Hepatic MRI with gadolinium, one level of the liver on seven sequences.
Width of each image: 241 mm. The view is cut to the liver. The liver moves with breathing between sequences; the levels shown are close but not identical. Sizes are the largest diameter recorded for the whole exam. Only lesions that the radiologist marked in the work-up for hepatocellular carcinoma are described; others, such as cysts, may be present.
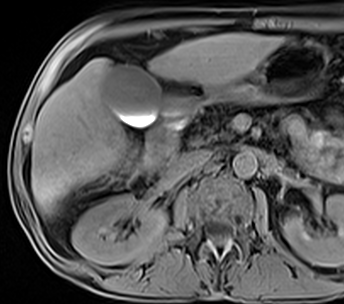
1. Unenhanced T1 fat-sat. A 1.5 cm nodule in segment V has low signal on pre-contrast T1.
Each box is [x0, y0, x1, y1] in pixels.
Bounding box of the nodule: [104, 132, 117, 144].
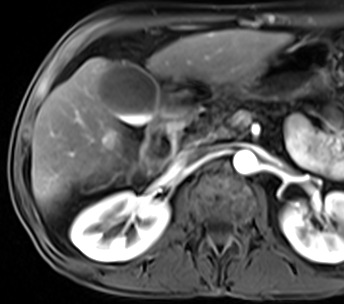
2. Fat-suppressed T1, arterial phase. The nodule enhances more than the liver in the arterial phase. Bounding box of the nodule: [102, 132, 116, 148].
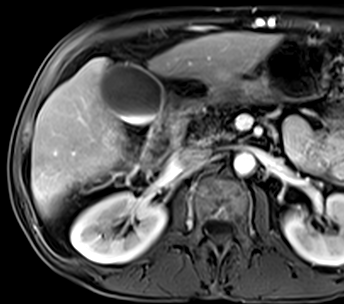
3. T1 fat-sat after contrast, portal venous phase. The nodule shows no washout in the portal venous phase and has no enhancing capsule. Position of the nodule: [104, 132, 115, 148].
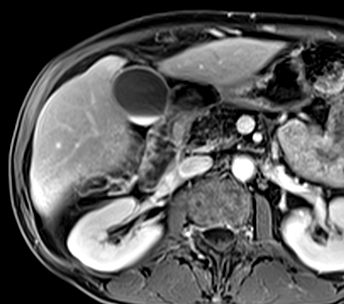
4. T1 fat-sat after contrast, delayed phase. The nodule is about isointense to the liver in the delayed phase. Position of the nodule: [114, 130, 124, 142].
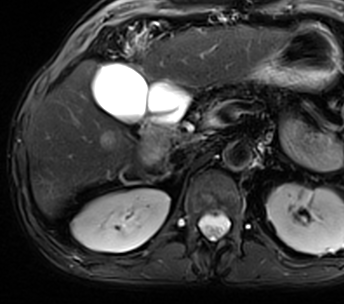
5. T2 fat-sat. The nodule is hyperintense on T2. Position of the nodule: [101, 131, 115, 149].
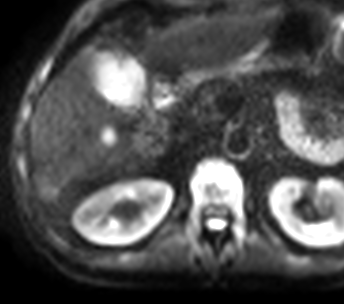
6. Diffusion-weighted, high b-value, b800. The nodule is much brighter than the liver on high b-value diffusion. The nodule lies within [99, 125, 113, 142].
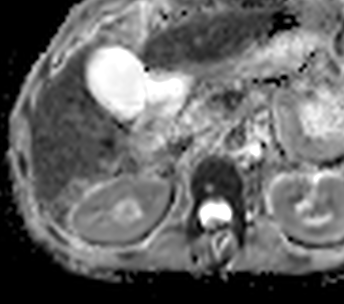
7. Apparent diffusion coefficient map. The nodule can be seen on the ADC map. Position of the nodule: [99, 125, 113, 146].
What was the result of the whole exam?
Nodule of 1.5 cm in segment V. LI-RADS category LR-4 (probably HCC). The major features alone give LR-3; ancillary features allow a step up to LR-4. Biopsy showed moderately differentiated hepatocellular carcinoma.